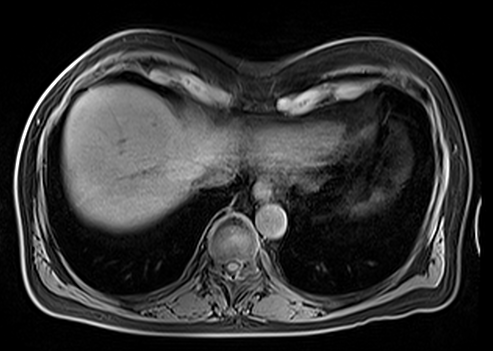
Liver MRI, axial image.
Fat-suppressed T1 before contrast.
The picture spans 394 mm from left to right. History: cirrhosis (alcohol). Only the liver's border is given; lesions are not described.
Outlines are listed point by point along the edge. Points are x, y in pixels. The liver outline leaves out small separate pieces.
Liver outline: 96,88 138,88 146,90 162,102 162,106 174,121 180,124 187,124 193,130 202,135 220,136 233,140 250,140 262,135 268,130 280,129 282,127 332,126 335,127 334,141 329,149 312,164 258,164 249,168 239,178 229,184 206,185 201,187 191,195 180,200 161,220 148,226 144,226 142,228 109,228 107,226 99,226 88,218 82,217 75,210 74,202 69,198 63,174 63,137 66,120 75,103.